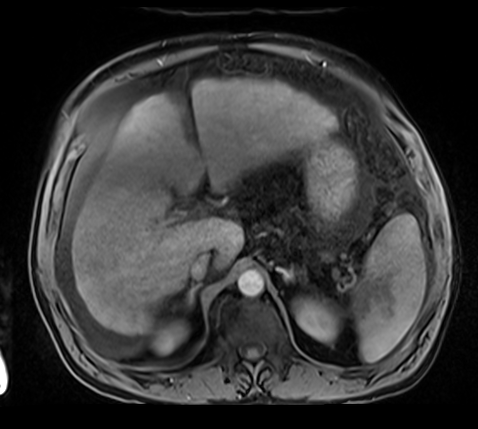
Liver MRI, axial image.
T1 fat-sat after contrast, arterial phase.
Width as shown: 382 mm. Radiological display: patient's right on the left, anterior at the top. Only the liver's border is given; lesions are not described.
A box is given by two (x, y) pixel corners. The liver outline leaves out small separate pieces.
The liver lies within (74, 81)-(338, 329).